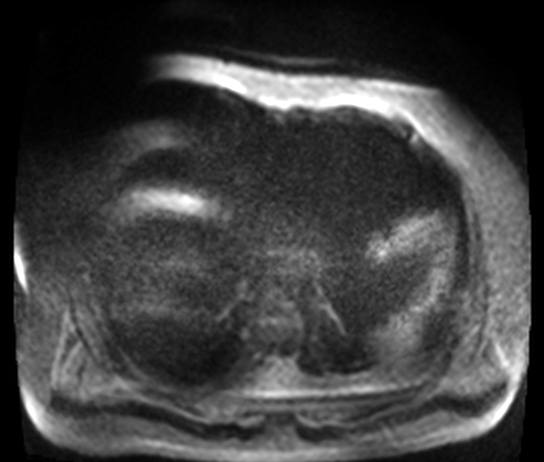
MRI of the liver, DWI at high b-value, b800, seven axial slices through the liver from superior to inferior.
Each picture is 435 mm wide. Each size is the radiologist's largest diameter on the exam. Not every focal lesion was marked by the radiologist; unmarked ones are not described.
Image 1
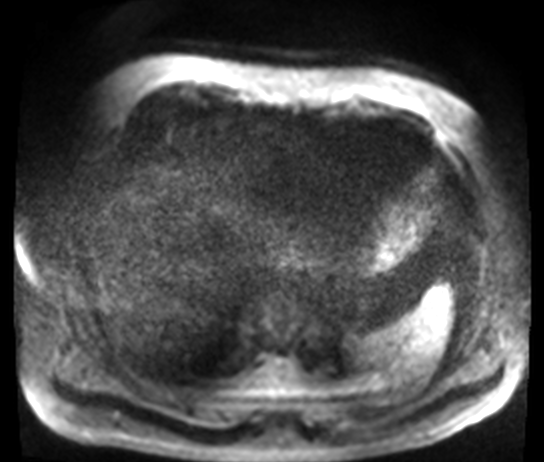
Image 2
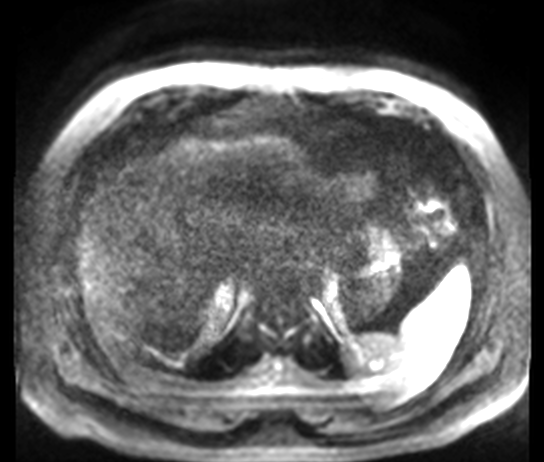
Image 3
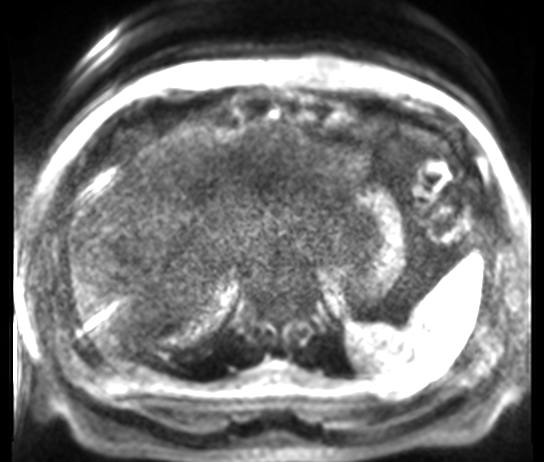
Image 4
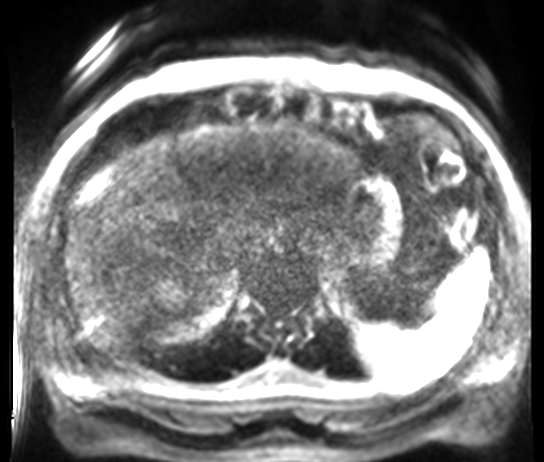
Image 5: A 32 mm segment VI lesion is hyperintense on high b-value diffusion.
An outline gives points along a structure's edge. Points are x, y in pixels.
The outline of the lesion runs through 164,283 171,283 183,295 185,299 185,308 181,312 178,313 167,310 162,305 160,301 160,291.
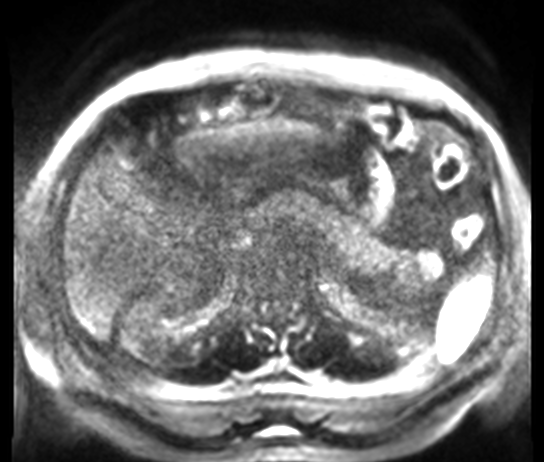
Image 6
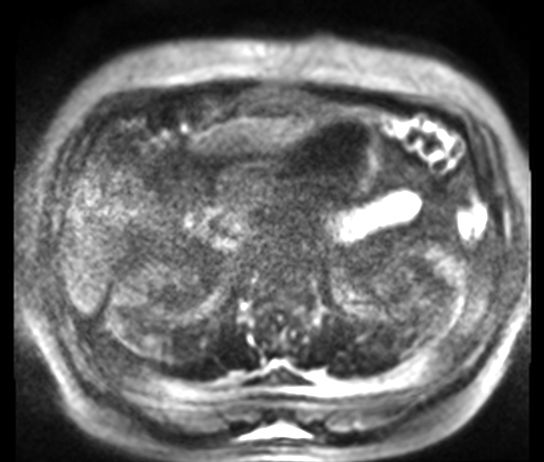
Image 7
IMPRESSION: One lesion marked on this exam: lesion of 32 mm in segment VI, LR-5, HCC by imaging. Recorded pattern: single tumor; Barcelona criteria: early stage. The liver is cirrhotic. Background liver as recorded for the exam: moderate cirrhotic distortion.